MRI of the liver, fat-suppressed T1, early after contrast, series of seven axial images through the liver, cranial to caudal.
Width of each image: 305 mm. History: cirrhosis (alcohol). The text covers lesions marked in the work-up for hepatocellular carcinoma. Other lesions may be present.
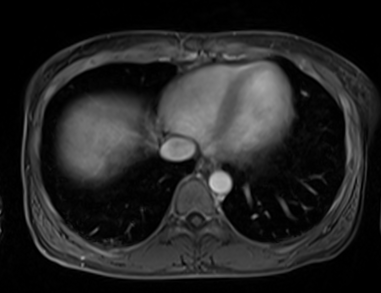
(1/7)
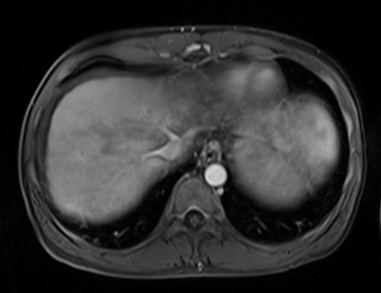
(2/7)
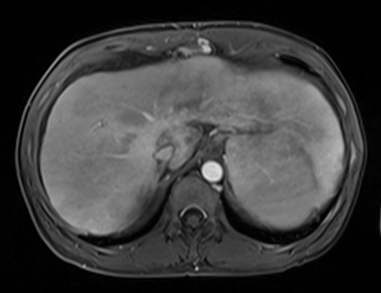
(3/7)
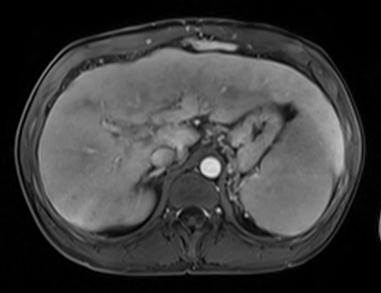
(4/7)
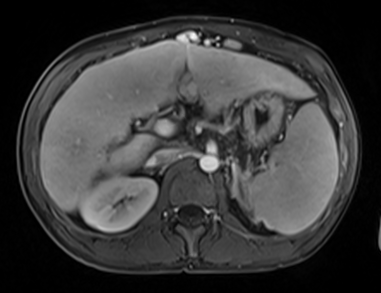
(5/7)
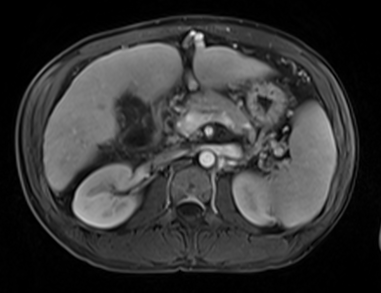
(6/7)
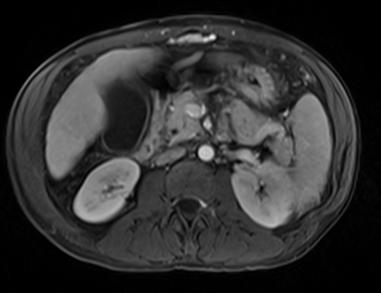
(7/7)
{"impression": "No hepatocellular carcinoma was diagnosed in this patient."}